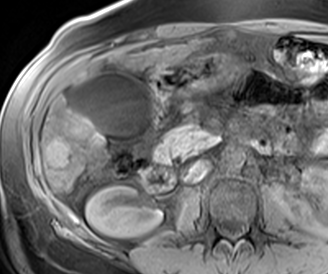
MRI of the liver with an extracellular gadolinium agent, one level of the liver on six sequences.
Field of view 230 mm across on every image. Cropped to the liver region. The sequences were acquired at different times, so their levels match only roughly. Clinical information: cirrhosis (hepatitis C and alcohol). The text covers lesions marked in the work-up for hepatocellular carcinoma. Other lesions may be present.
Image 1 of 6: Fat-suppressed T1 before contrast. A 21 mm segment VI observation has high signal on pre-contrast T1.
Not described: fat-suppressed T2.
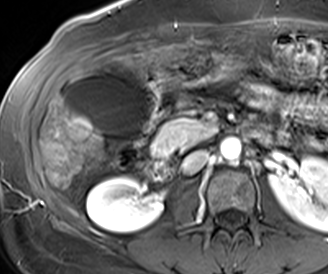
Image 2 of 6: Arterial phase T1 with fat suppression. The 21 mm observation in segment VI can be seen in the arterial phase.
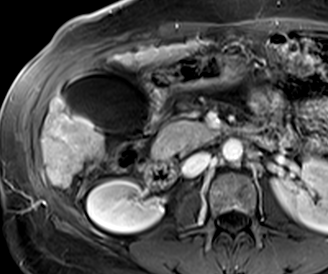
Image 3 of 6: T1 fat-sat after contrast, portal venous phase. The 21 mm observation in segment VI cannot be told from the liver in the portal venous phase.
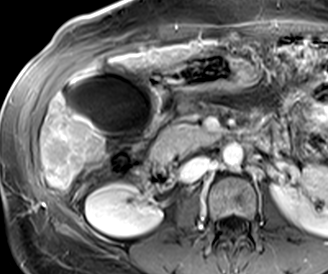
Image 4 of 6: T1 fat-sat after contrast, delayed phase. The 21 mm observation in segment VI shows washout in the delayed phase.
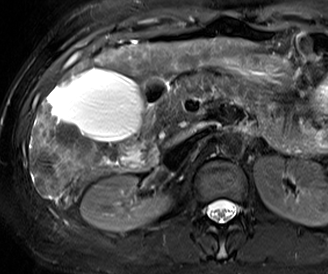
Image 5 of 6: T2 with fat suppression.
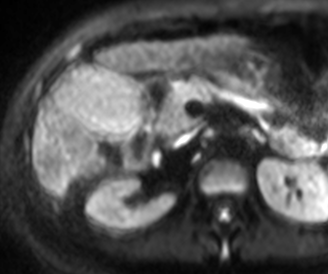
Image 6 of 6: Diffusion-weighted, high b-value (b = 600 s/mm²). The 21 mm observation in segment VI cannot be told from the liver on high b-value diffusion.
Summary: 21 mm observation in segment VI. Major LI-RADS features recorded: arterial phase hyperenhancement and washout. LI-RADS LR-5. Diagnosed as hepatocellular carcinoma on imaging. A further 18 mm segment VI observation is also in view (LR-5, HCC by imaging).